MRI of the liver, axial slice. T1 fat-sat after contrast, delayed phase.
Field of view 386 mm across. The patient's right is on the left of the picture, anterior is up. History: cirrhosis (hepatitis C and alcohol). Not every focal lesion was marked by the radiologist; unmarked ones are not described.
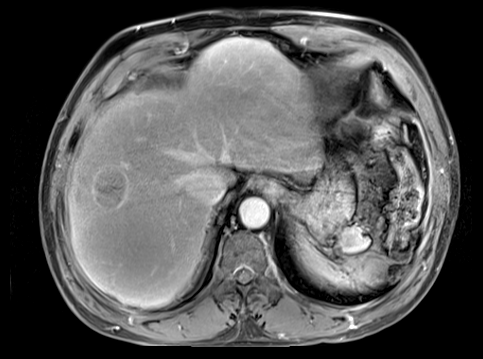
Reading: A 2.1 cm segment 8 observation is seen. It shows subtle washout in the delayed phase. An enhancing capsule in the delayed phase was recorded for this lesion. A 3.7 cm segment 8 observation is seen. It is darker than the liver in the delayed phase (washout) and has an enhancing capsule.
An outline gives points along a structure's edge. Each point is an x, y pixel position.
Outline of the 21 mm observation in segment 8: (78, 187) (85, 188) (87, 191) (86, 202) (81, 208) (73, 207) (70, 202) (72, 192). Outline of the 37 mm observation in segment 8: (108, 168) (118, 168) (121, 171) (127, 185) (125, 188) (127, 192) (125, 201) (114, 208) (102, 207) (94, 201) (95, 177) (99, 172).
Impression: Whole exam. The 21 mm observation in segment 8: LR-5, HCC by imaging. The 37 mm observation in segment 8: LR-5, biopsy-proven HCC.